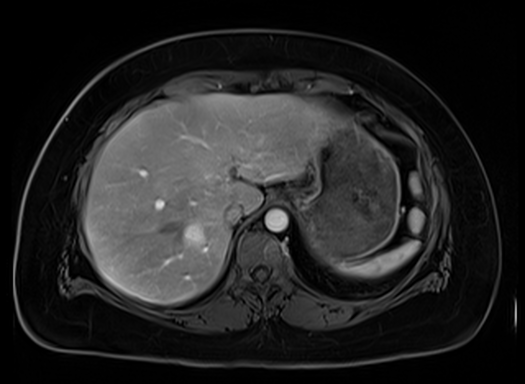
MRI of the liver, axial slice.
Arterial phase T1 with fat suppression.
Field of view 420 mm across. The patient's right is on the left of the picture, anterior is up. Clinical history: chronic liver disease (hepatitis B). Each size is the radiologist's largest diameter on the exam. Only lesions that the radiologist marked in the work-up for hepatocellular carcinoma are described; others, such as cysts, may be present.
There is an observation of 21 mm in segment VII. It is hyperenhancing in the arterial phase. With all sequences, the radiologist's category is LR-5 (definitely HCC). Biopsy: well differentiated hepatocellular carcinoma.